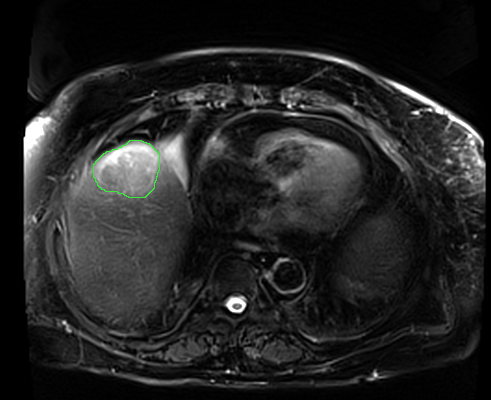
Liver MRI, axial image.
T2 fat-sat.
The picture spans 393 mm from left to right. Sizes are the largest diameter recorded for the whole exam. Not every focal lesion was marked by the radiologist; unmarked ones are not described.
A 57 mm lesion in segment 8 is seen. It is brighter than the liver on T2.
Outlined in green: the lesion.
On the whole exam it was read as LR-5, definitely HCC. Diagnosed as hepatocellular carcinoma on imaging.